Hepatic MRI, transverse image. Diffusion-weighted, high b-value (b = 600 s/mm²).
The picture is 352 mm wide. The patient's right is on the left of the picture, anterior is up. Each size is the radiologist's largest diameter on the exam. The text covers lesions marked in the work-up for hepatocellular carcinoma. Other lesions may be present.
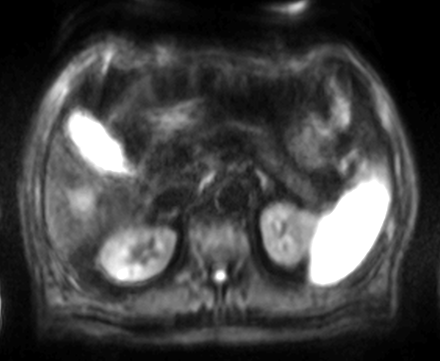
A 30 mm mass in segment 5 is seen. It is hyperintense on high b-value diffusion.
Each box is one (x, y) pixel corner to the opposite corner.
The mass lies within (69, 186) to (95, 219). Reading of the full exam: LR-5 (definitely HCC). Diagnosed as hepatocellular carcinoma on imaging.